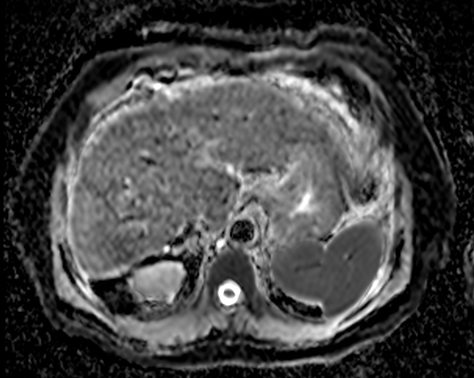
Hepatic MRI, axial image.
ADC map.
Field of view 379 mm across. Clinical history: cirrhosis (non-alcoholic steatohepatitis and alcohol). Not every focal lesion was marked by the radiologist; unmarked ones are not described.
Findings: A 63 mm lesion in segments V, VI, VII and VIII is seen. It is visible on the ADC map.
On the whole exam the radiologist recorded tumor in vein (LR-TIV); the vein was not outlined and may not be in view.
Impression: Biopsy: hepatocellular carcinoma.